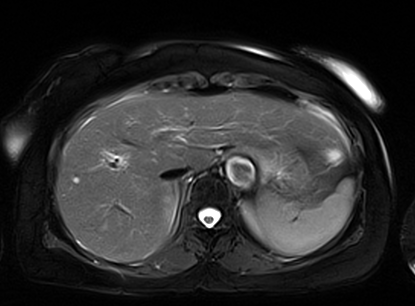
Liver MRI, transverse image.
T2 with fat suppression.
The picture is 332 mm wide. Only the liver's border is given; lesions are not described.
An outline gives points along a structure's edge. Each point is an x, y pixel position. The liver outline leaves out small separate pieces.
Liver outline: 223,95 240,95 242,97 263,98 265,100 278,101 289,106 294,106 304,112 315,115 337,132 339,137 327,151 324,149 321,151 302,151 287,145 257,148 254,146 248,146 244,143 230,141 216,148 207,161 198,167 193,164 189,166 165,167 160,172 160,178 165,184 161,203 163,213 162,229 152,245 141,253 134,254 132,256 113,256 111,254 106,254 94,248 77,234 62,207 62,164 71,141 87,124 95,117 134,100 161,100 163,98 166,100 168,98 175,97 182,98 184,100 200,101 213,97 221,97.